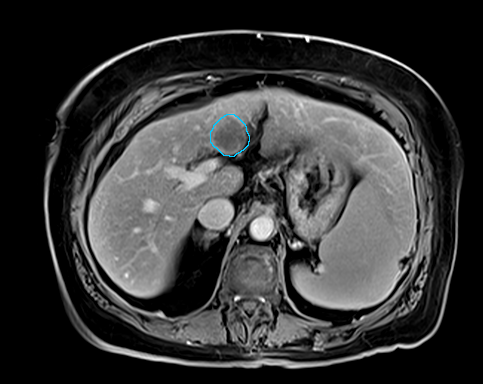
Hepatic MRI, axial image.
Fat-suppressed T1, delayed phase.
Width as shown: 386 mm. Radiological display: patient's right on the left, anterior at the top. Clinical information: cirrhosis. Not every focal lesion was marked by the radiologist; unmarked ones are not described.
Reading: There is a 4.4 cm segment 4 lesion. It shows washout in the delayed phase. This slice passes off its center. The radiologist also recorded an enhancing capsule in the delayed phase.
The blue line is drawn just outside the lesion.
Impression: With all sequences, the radiologist's category is LR-5, definitely HCC. Diagnosed as hepatocellular carcinoma on imaging.